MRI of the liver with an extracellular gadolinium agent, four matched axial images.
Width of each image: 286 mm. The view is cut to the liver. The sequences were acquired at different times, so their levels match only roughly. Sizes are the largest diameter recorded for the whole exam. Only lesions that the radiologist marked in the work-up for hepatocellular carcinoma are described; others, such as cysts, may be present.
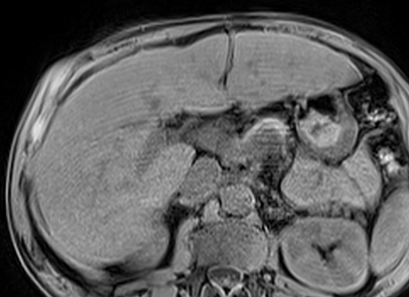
Image 1 of 4: Fat-suppressed T1 before contrast. The nodule of 22 mm in segment 5 is not visible on pre-contrast T1.
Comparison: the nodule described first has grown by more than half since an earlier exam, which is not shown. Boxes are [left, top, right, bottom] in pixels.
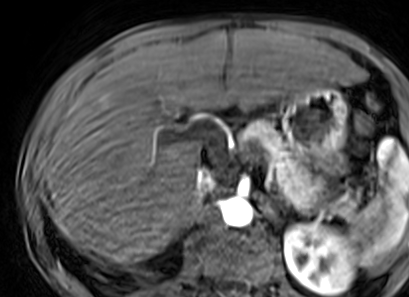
Image 2 of 4: Arterial phase T1 with fat suppression. The nodule shows arterial phase hyperenhancement. The nodule lies within [98, 93, 109, 111].
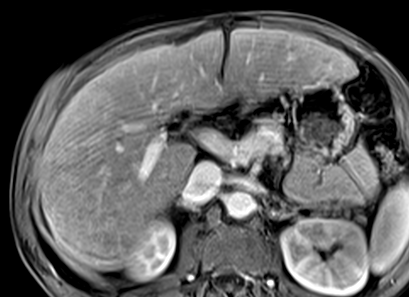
Image 3 of 4: Fat-suppressed T1, portal venous phase. The nodule is about isointense to the liver in the portal venous phase and has an enhancing capsule. The nodule lies within [94, 96, 109, 113].
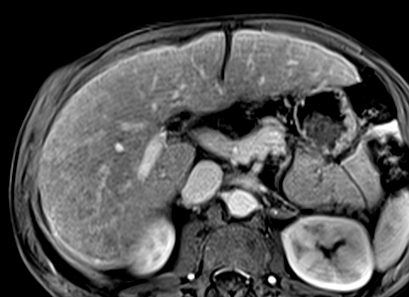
Image 4 of 4: T1 fat-sat after contrast, delayed phase. The nodule is partly darker than the liver in the delayed phase (subtle washout) and has an enhancing capsule. The nodule lies within [93, 94, 109, 117].
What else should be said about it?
These views pass off its widest part.
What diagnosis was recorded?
22 mm segment 5 nodule. LI-RADS category LR-5 (definitely HCC). Tissue diagnosis: poorly differentiated HCC.